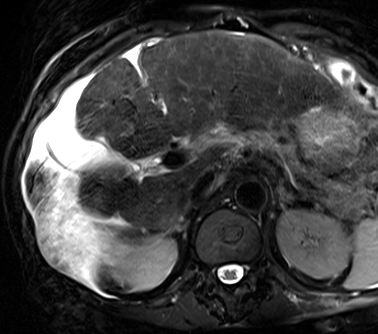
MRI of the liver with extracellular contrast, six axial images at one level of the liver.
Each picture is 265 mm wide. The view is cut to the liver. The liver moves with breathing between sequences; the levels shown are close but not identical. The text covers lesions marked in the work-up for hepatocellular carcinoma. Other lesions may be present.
Image 1: T2 fat-sat.
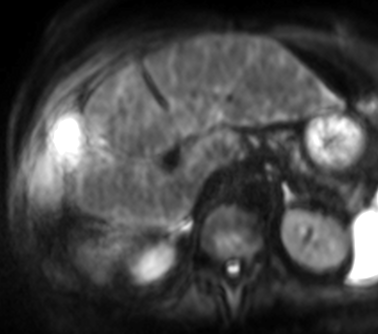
Image 2: DWI at high b-value (b = 600).
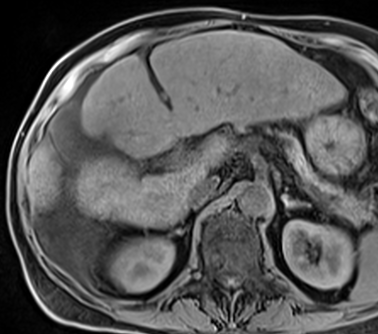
Image 3: Pre-contrast T1 with fat suppression.
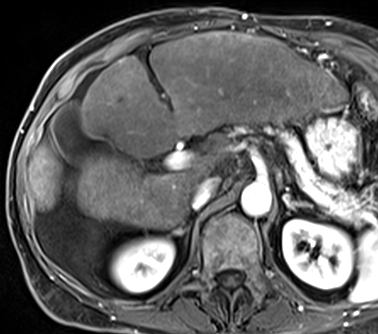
Image 4: T1 fat-sat after contrast, arterial phase.
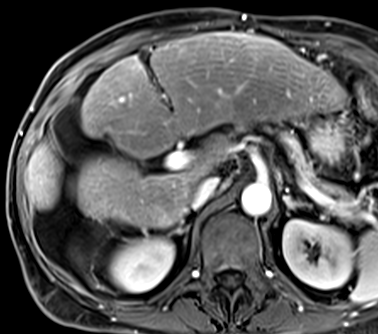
Image 5: Fat-suppressed T1, portal venous phase.
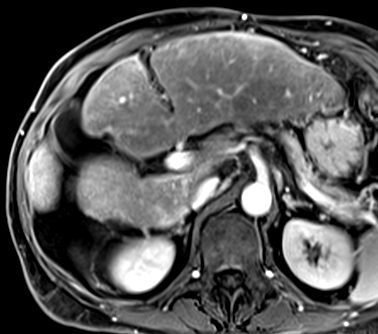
Image 6: T1 fat-sat after contrast, delayed phase.
Summary: This patient had no HCC. Background: cirrhosis.